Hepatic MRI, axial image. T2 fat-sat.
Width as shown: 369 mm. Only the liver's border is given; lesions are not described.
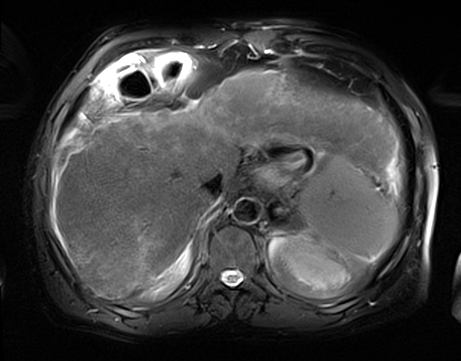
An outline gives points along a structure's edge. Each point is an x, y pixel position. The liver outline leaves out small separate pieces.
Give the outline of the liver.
The liver's border passes through 246,73 272,74 306,91 326,96 344,97 364,106 381,123 390,137 390,151 381,164 379,174 372,174 367,171 355,159 346,154 339,152 326,154 306,142 288,145 276,139 268,139 259,145 236,145 239,155 236,168 229,182 224,189 222,174 220,173 203,184 202,187 210,193 212,199 195,221 186,242 161,270 143,282 117,290 97,286 87,279 80,271 74,252 59,221 60,184 70,159 94,143 110,126 119,121 131,118 155,117 157,115 187,114 192,112 219,85.